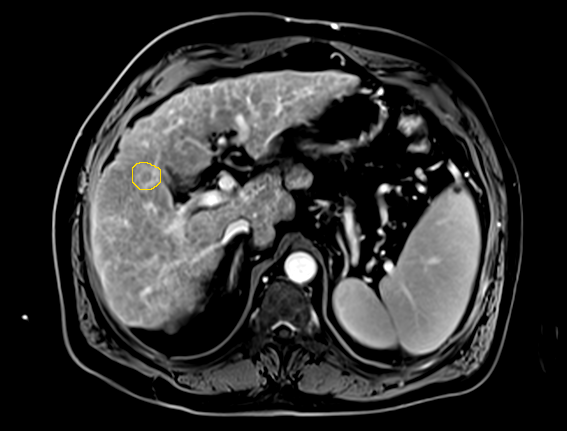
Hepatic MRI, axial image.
T1 fat-sat after contrast, delayed phase.
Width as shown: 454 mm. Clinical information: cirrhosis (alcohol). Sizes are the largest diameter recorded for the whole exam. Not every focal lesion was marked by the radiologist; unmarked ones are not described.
FINDINGS: A lesion of 48 mm in segment V is seen. It has nearly the same signal as the liver in the delayed phase and is bordered by an enhancing capsule. It is cut away from its widest part here. The radiologist also recorded washout in the delayed phase, which is at most subtle on this image.
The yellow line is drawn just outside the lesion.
Conclusion: On the whole exam it was read as LR-5 (definitely HCC). Tissue diagnosis: well differentiated HCC.